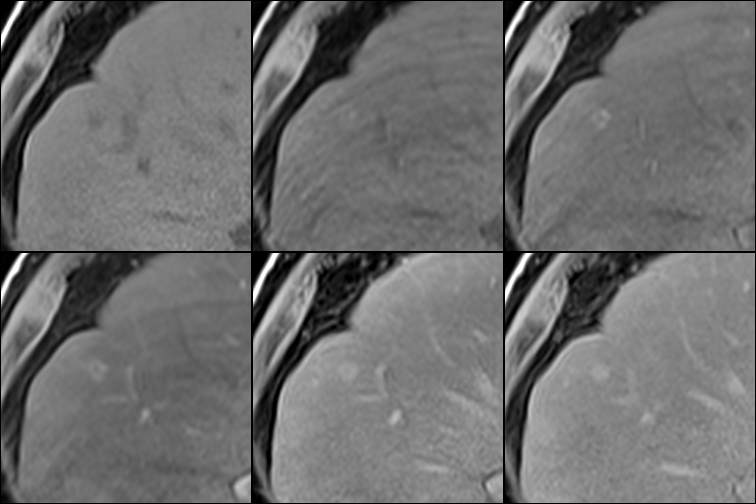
MRI of the liver with gadolinium, a panel of six enlarged axial views of the same region.
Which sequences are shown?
Top row, left to right: pre-contrast T1; first of three arterial acquisitions; arterial phase, second of three in one breath-hold. Bottom row: arterial phase, third of three in one breath-hold; portal venous phase; delayed phase.
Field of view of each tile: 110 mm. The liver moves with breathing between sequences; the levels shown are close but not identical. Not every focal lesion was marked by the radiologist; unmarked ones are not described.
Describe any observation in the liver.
There is a 12 mm segment 8 lesion. It is darker than the liver on pre-contrast T1. It is brighter than the liver in the arterial phase. It does not wash out in the portal venous phase and shows no capsule. It shows no washout in the delayed phase.
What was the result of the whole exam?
12 mm lesion in segment 8. LI-RADS LR-2. Recorded as a hemangioma.